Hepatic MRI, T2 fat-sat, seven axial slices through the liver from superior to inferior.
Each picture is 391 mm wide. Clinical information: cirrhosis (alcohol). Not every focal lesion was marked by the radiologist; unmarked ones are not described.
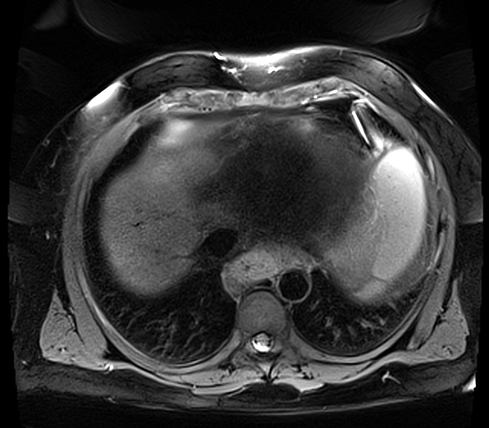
Image 1 of 7
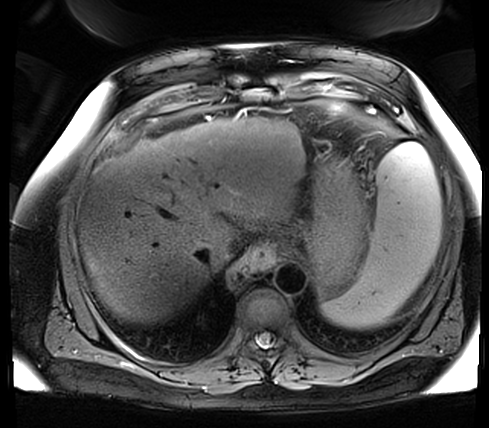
Image 2 of 7
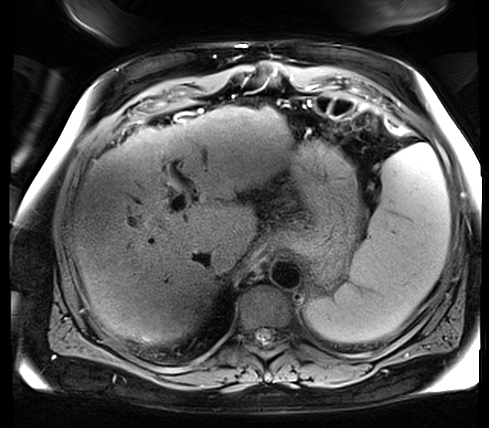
Image 3 of 7
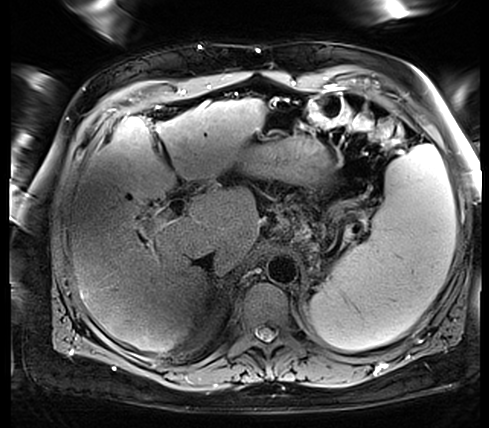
Image 4 of 7
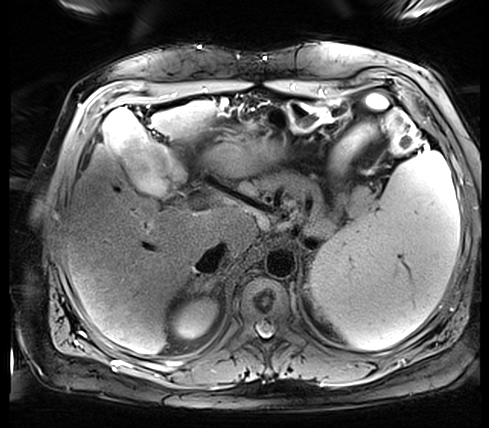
Image 5 of 7
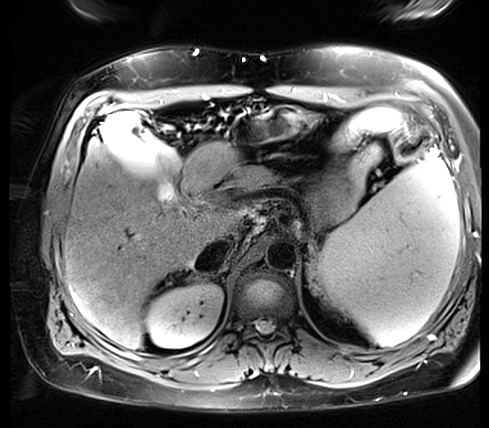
Image 6 of 7
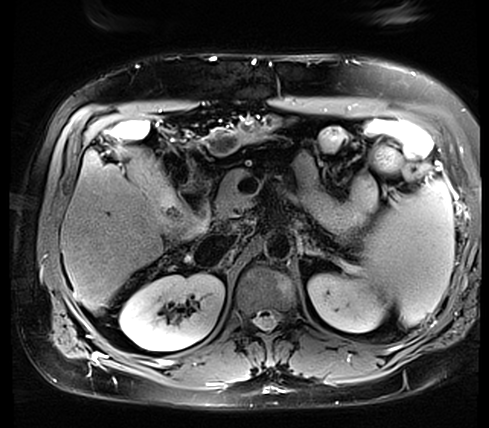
Image 7 of 7
Conclusion: No HCC was found on this exam.